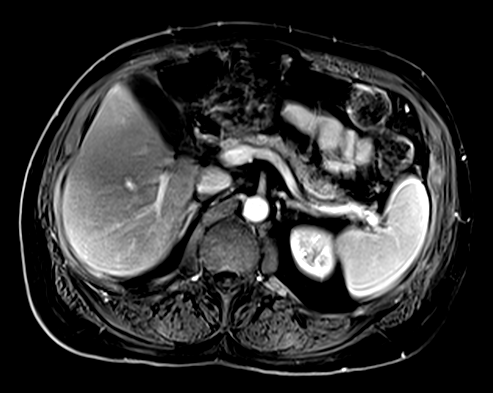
Liver MRI, transverse image.
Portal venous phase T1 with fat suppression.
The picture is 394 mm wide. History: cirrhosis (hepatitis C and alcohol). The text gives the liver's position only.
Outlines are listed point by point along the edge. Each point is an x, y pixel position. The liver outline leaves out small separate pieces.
Liver outline: (120, 83) (122, 83) (131, 92) (140, 110) (157, 129) (163, 142) (171, 149) (173, 159) (179, 160) (181, 158) (188, 158) (192, 160) (196, 166) (192, 189) (190, 191) (190, 195) (185, 201) (181, 217) (174, 231) (170, 246) (154, 262) (138, 273) (131, 274) (129, 276) (113, 276) (109, 273) (102, 273) (91, 265) (75, 247) (64, 216) (66, 196) (68, 194) (68, 182) (72, 171) (77, 163) (86, 139) (99, 116) (105, 99).